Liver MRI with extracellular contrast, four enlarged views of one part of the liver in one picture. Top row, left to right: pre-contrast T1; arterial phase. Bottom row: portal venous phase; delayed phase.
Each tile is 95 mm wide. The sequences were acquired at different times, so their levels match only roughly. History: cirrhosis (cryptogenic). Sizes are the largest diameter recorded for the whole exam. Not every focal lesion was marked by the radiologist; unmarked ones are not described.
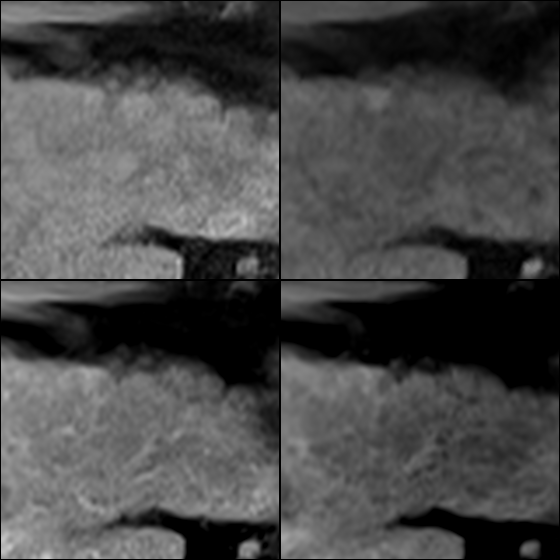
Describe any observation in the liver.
This image shows an observation of 10 mm in segment 2. It enhances more than the liver in the arterial phase. It is not visible on pre-contrast T1, in the portal venous phase or in the delayed phase. It is small, is seen only after contrast and enhances in the arterial phase without washout, which fits nodule-like arterial phase hyperenhancement (NAPH).
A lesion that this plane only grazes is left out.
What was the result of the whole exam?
Observation of 10 mm in segment 2. Major LI-RADS features recorded: arterial phase hyperenhancement. LI-RADS category LR-3 (intermediate probability of malignancy). Recorded as a presumed dysplastic nodule; not diagnosed as HCC.